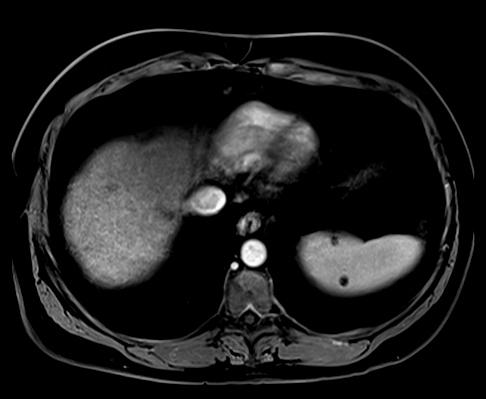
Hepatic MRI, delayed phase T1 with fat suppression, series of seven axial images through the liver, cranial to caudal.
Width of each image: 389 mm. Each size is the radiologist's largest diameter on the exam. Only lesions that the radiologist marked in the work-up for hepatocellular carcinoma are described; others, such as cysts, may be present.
Image 1 of 7: A 1.4 cm lesion in segment 8 shows washout in the delayed phase.
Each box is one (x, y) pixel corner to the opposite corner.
Position of the lesion in segment 8: (108, 184) to (119, 190).
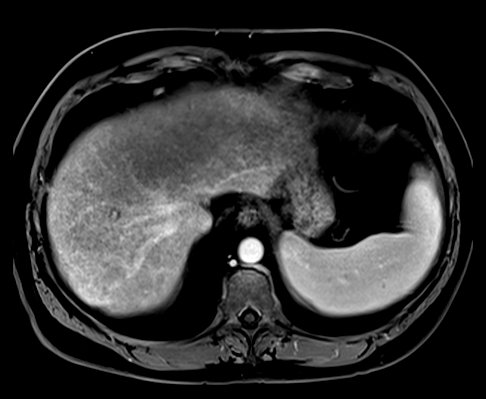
Image 2 of 7
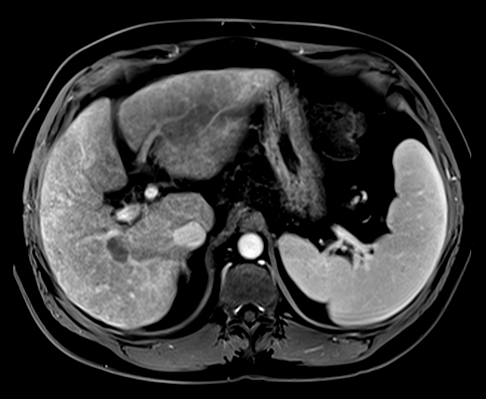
Image 3 of 7: A lesion of 2.9 cm in segment 7 shows washout in the delayed phase and is bordered by an enhancing capsule. The lesion in segment 7 lies within (105, 231) to (129, 263).
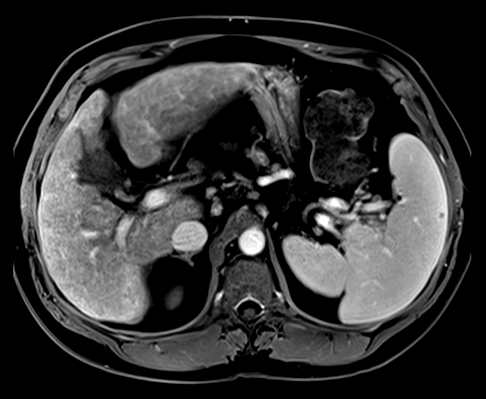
Image 4 of 7
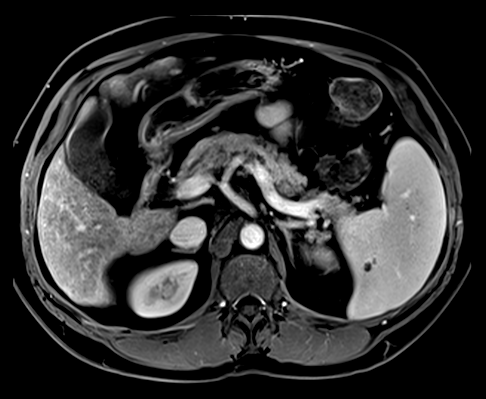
Image 5 of 7
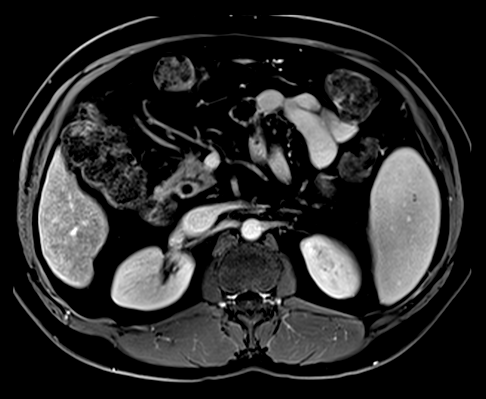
Image 6 of 7
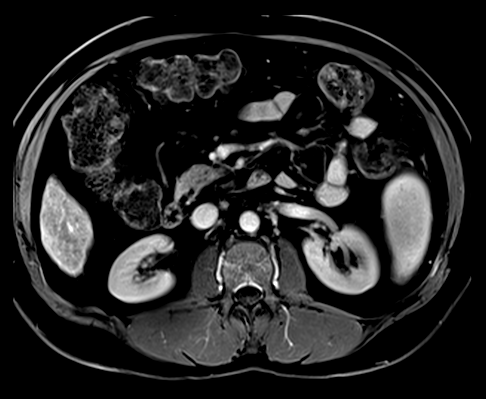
Image 7 of 7
Impression: Marked on the whole exam (two): lesion of 1.4 cm in segment 8, LR-4, presumed dysplastic nodule; 2.9 cm lesion in segment 7, LR-5, HCC by imaging. Recorded pattern: multiple tumors; Barcelona criteria: early stage. Known cirrhosis. The radiologist recorded moderate cirrhotic distortion and a nodular contour.